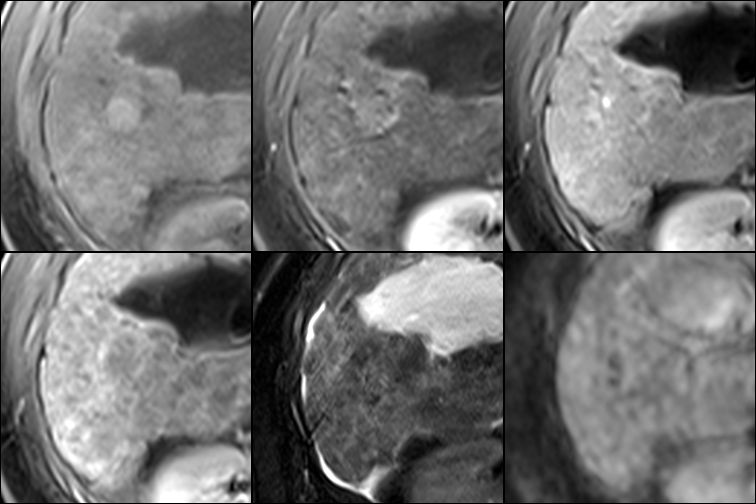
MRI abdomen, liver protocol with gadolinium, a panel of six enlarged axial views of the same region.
Tiles from left to right. Upper row: pre-contrast T1; arterial phase; portal venous phase. Lower row: delayed phase; fat-suppressed T2; high-b DWI.
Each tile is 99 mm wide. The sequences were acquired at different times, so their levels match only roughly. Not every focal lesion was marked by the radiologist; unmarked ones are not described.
Findings: A 16 mm lesion in segment 5 is seen. It is hyperintense on pre-contrast T1. It is hyperintense in the arterial phase. It is not visible in the portal venous phase, in the delayed phase, on T2 or on high b-value diffusion.
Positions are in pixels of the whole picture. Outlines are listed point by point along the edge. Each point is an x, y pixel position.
On the arterial phase tile, the outline of the lesion runs through (371, 98) (382, 98) (389, 105) (389, 120) (377, 132) (365, 129) (358, 122) (361, 105).
Summary: 16 mm lesion in segment 5. LI-RADS category LR-3 (intermediate probability of malignancy). The radiologist's working diagnosis was a dysplastic nodule.